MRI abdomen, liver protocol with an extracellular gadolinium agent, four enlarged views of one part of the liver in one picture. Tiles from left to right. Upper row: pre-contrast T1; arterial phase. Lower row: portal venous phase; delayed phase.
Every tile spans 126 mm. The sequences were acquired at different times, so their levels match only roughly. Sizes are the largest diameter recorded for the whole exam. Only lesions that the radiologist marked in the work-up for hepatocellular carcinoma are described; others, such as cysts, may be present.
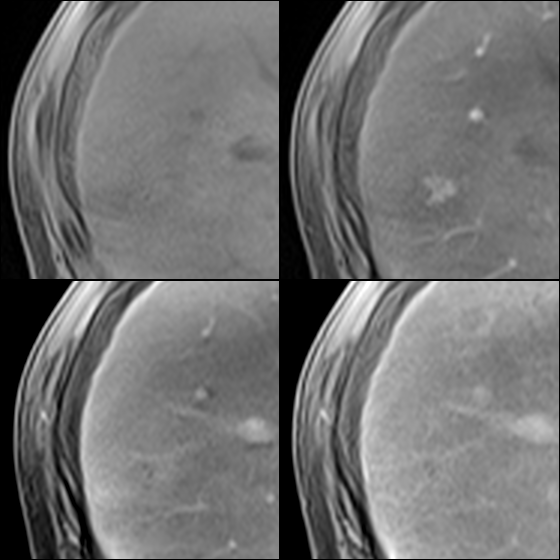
- Findings: A lesion of 1.8 cm in segment VII is seen. It shows arterial phase hyperenhancement. It has nearly the same signal as the liver in the portal venous phase. It shows subtle washout in the delayed phase. It cannot be told from the liver on pre-contrast T1. An enhancing capsule was recorded for this lesion.
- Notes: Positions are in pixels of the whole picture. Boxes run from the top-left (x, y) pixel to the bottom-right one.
- Position: On the portal venous phase tile, the lesion lies within (141, 456) to (175, 482). Position of the lesion on the delayed phase tile: (419, 456) to (454, 485).
- Impression: Lesion of 1.8 cm in segment VII. LR-5, definitely HCC. Diagnosed as hepatocellular carcinoma on imaging.